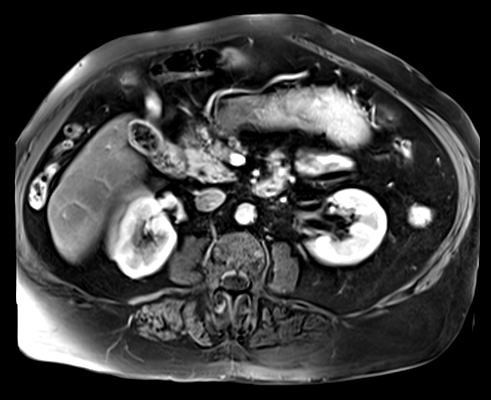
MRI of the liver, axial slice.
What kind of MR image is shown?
Portal venous phase T1 with fat suppression.
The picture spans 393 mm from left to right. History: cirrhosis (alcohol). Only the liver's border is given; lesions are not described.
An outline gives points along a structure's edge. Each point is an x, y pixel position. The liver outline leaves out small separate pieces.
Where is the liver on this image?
The outline of the liver runs through 121,118 126,118 131,125 131,137 135,149 146,162 146,179 128,189 113,206 101,233 100,242 91,261 88,264 75,264 67,260 53,239 53,234 49,227 49,220 47,218 47,192 53,181 58,176 59,171 72,158 82,143 105,126 108,126.